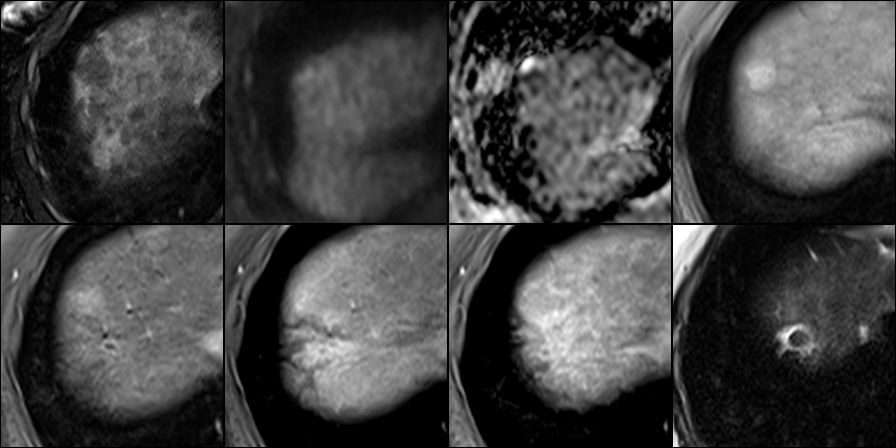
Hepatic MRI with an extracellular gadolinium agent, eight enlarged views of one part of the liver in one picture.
Tiles from left to right. Upper row: fat-suppressed T2; high-b DWI; ADC map; pre-contrast T1. Lower row: arterial phase; portal venous phase; delayed phase; T2 HASTE.
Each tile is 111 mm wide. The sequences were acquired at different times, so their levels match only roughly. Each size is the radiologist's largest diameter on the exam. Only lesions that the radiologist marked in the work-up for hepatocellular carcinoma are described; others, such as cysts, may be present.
There is a nodule of 16 mm in segment VIII. It is hyperintense on pre-contrast T1. It is brighter than the liver in the arterial phase. It has nearly the same signal as the liver in the delayed phase and has no enhancing capsule. It has no correlate on high b-value diffusion or in the portal venous phase. Washout in the delayed phase was recorded for this lesion and is subtle at most on these views.
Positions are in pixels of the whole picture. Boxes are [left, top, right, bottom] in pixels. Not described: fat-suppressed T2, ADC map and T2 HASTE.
Position of the nodule on the delayed phase tile: [524, 289, 553, 315]. LI-RADS category LR-5 (definitely HCC). HCC by imaging criteria.